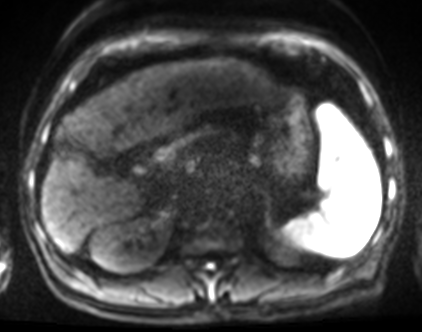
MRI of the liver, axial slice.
Diffusion-weighted, high b-value (b = 800 s/mm²).
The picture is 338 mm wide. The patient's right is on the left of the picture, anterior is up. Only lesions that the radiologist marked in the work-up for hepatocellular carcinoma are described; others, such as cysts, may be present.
FINDINGS: 29 mm observation in segment 5. It is slightly brighter than the liver on high b-value diffusion. This slice passes off its center.
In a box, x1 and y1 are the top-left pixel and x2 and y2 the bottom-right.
The observation lies within x1=69 y1=163 x2=89 y2=182.
Conclusion: With all sequences, the radiologist's category is LI-RADS category LR-5 (definitely HCC). Biopsy: well differentiated hepatocellular carcinoma.